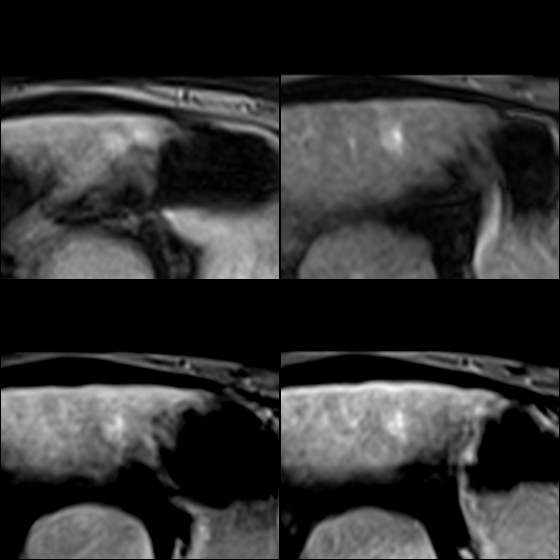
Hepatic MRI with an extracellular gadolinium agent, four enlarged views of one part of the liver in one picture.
Tiles from left to right. Upper row: pre-contrast T1; arterial phase. Lower row: portal venous phase; delayed phase.
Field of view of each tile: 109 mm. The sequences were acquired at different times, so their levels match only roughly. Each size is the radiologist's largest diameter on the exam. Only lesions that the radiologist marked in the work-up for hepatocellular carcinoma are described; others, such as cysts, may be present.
Findings: This image shows a 12 mm observation in segment III. It is brighter than the liver on pre-contrast T1. It is hyperenhancing in the arterial phase. It is brighter than the liver in the portal venous phase and shows no capsule. It is brighter than the liver in the delayed phase. The radiologist also recorded washout, which is hard to see on these views.
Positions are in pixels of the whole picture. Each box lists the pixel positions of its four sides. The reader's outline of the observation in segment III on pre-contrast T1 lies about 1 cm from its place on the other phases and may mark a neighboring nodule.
Position of the observation on the delayed phase tile: left=385, top=415, right=404, bottom=437. Position of the observation on the pre-contrast T1 tile: left=105, top=131, right=124, bottom=150.
Impression: 12 mm segment III observation. Major features: arterial phase hyperenhancement and washout. LI-RADS category LR-5 (definitely HCC). Diagnosed as hepatocellular carcinoma on imaging.